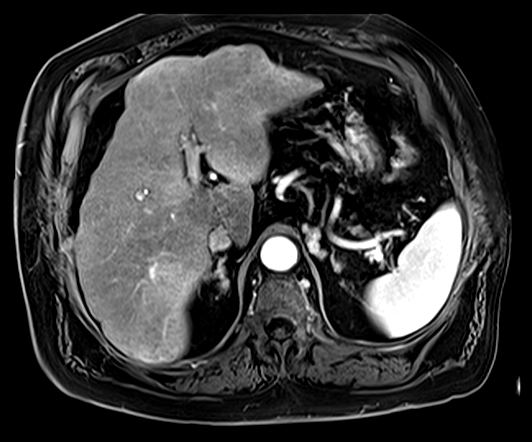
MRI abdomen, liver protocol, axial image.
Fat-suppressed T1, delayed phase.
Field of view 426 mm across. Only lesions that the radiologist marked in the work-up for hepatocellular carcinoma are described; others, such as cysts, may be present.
No HCC was found on this exam. The liver is cirrhotic.